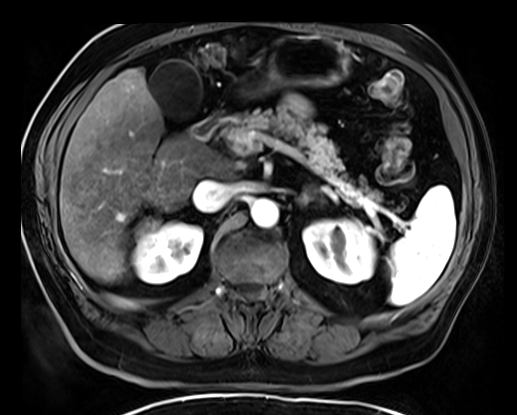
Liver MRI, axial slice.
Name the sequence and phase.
T1 fat-sat after contrast, arterial phase.
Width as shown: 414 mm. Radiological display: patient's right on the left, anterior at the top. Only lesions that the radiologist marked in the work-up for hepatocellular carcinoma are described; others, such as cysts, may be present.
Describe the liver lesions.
Nodule of 12 mm in segment 6. It shows arterial phase hyperenhancement.